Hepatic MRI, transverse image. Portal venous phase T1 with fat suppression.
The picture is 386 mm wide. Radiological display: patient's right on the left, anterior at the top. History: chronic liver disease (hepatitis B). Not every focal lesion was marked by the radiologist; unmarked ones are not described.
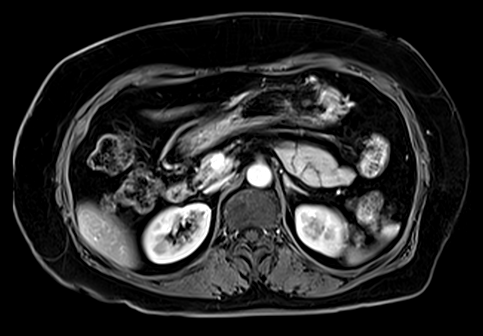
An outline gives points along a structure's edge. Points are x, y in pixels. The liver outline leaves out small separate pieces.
The liver's border passes through (84, 206) (93, 207) (103, 216) (115, 222) (126, 233) (131, 244) (131, 254) (134, 260) (130, 266) (121, 264) (108, 257) (89, 241) (80, 229) (79, 210) (80, 207).